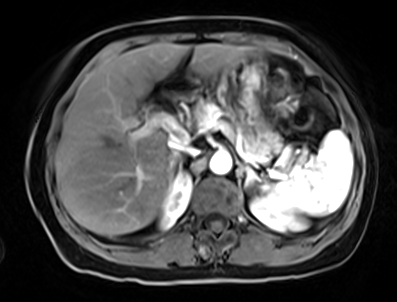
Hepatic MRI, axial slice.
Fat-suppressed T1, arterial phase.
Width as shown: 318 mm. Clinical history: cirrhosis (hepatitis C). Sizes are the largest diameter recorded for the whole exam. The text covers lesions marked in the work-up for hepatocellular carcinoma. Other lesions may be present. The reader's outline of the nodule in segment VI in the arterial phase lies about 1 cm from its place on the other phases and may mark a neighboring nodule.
Findings: There is a segment VI nodule. It is about isointense to the liver in the arterial phase.